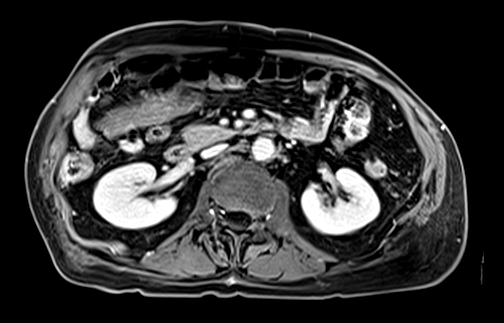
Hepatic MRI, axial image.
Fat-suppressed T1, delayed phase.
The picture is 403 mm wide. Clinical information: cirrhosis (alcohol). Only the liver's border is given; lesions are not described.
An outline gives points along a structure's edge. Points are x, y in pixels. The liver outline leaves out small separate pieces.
Liver outline: 153,100 167,103 171,110 168,118 157,124 139,126 126,132 111,132 106,125 106,122 101,118 106,109 121,103.